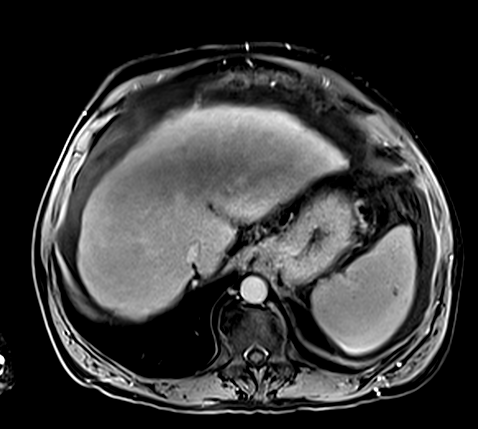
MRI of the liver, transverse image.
T1 fat-sat after contrast, delayed phase.
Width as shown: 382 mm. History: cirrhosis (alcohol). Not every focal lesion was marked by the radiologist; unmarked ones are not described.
15 mm segment VII lesion. It shows washout in the delayed phase. The radiologist also recorded an enhancing capsule in the delayed phase. On the whole exam it was read as LI-RADS category LR-5 (definitely HCC). Biopsy showed moderately differentiated hepatocellular carcinoma.